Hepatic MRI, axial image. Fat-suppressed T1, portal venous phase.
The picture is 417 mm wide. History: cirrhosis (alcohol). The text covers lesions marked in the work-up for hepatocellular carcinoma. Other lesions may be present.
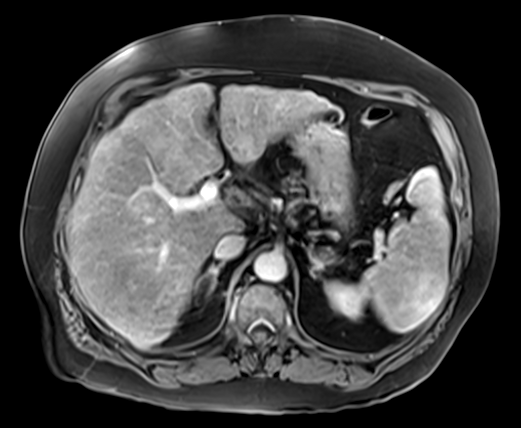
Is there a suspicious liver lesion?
1.1 cm lesion in segment VII. It shows no washout in the portal venous phase and shows no capsule. There is a lesion of 1.4 cm in segment V. It has nearly the same signal as the liver in the portal venous phase. An enhancing capsule in the portal venous phase was recorded for this lesion. Washout in the portal venous phase was recorded for this lesion and is subtle at most on this image. There is a 2.5 cm lesion in segment III. It is brighter than the liver in the portal venous phase. The radiologist also recorded an enhancing capsule in the portal venous phase. Washout in the portal venous phase was recorded for this lesion but is not obvious on this image.
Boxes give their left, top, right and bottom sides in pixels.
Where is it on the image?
The lesion in segment VII lies within left=127, top=282, right=134, bottom=291. The lesion in segment V lies within left=135, top=197, right=147, bottom=212. The lesion in segment III lies within left=233, top=135, right=257, bottom=160.
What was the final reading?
Whole exam. The lesion in segment VII: LR-3, presumed dysplastic nodule. The lesion in segment V: LR-5, HCC by imaging. The lesion in segment III: LR-5, HCC by imaging.